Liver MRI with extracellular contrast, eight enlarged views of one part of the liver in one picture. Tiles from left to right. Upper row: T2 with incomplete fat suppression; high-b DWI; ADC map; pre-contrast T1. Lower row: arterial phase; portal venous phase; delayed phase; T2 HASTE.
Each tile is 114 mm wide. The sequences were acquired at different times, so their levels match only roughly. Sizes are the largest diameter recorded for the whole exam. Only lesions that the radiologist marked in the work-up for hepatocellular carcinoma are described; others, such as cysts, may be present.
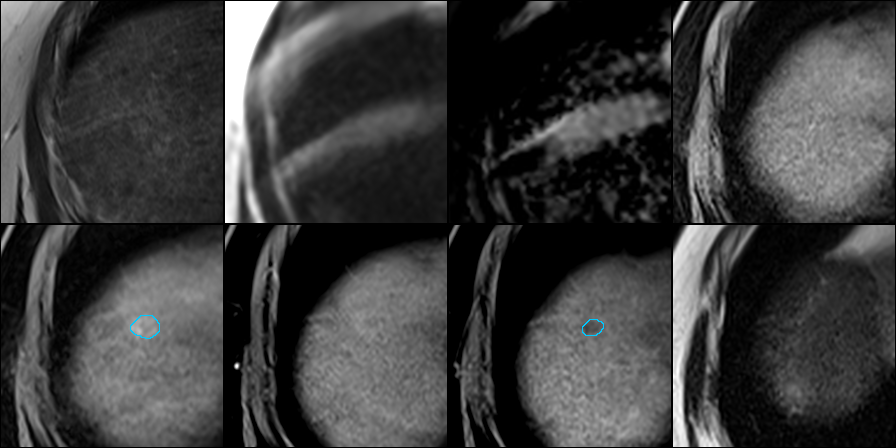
A nodule of 14 mm in segment 8 is seen. It enhances more than the liver in the arterial phase. It washes out in the delayed phase. It cannot be told from the liver on high b-value diffusion, on pre-contrast T1 or in the portal venous phase.
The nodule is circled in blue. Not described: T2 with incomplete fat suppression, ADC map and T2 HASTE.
Major features: arterial phase hyperenhancement and washout. LR-4 (probably HCC). The major features alone would give LR-5; the radiologist chose one step lower. Recorded as a presumed dysplastic nodule; not diagnosed as HCC.